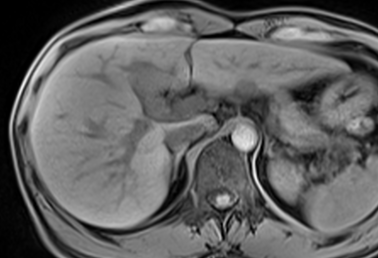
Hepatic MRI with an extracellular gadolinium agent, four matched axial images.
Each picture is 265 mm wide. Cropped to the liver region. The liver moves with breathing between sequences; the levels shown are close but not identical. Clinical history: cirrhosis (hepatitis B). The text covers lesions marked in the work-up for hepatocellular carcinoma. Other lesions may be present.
1. Fat-suppressed T1 before contrast. A lesion of 18 mm in segment 3 is hypointense on pre-contrast T1.
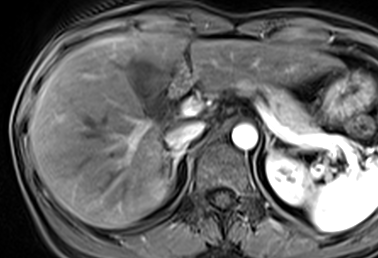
2. Arterial phase T1 with fat suppression. The lesion shows arterial phase hyperenhancement.
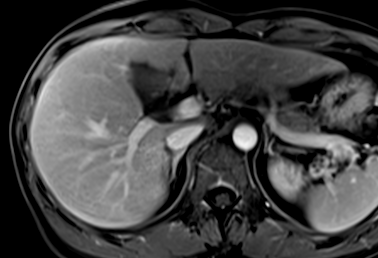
3. Portal venous phase T1 with fat suppression. The lesion washes out in the portal venous phase.
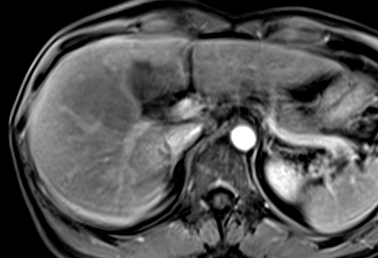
4. T1 fat-sat after contrast, delayed phase. The lesion shows washout in the delayed phase.
{"findings": "The radiologist also recorded an enhancing capsule.", "impression": "18 mm lesion in segment 3. LI-RADS LR-5. Tissue diagnosis: moderately differentiated HCC."}